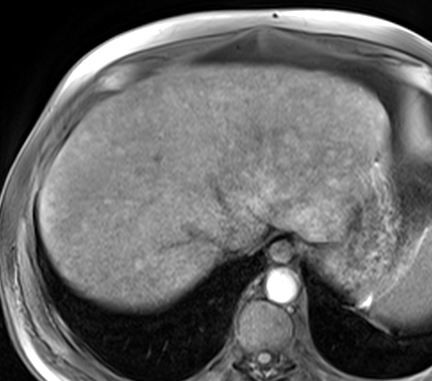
MRI abdomen, liver protocol with an extracellular gadolinium agent, six axial images at one level of the liver.
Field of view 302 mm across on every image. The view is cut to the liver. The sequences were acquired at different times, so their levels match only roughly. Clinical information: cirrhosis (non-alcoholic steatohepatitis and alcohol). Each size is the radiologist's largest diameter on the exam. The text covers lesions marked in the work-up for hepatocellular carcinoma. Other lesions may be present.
1. Pre-contrast T1 with fat suppression. The lesion of 2.8 cm in segment 2 has no correlate on pre-contrast T1.
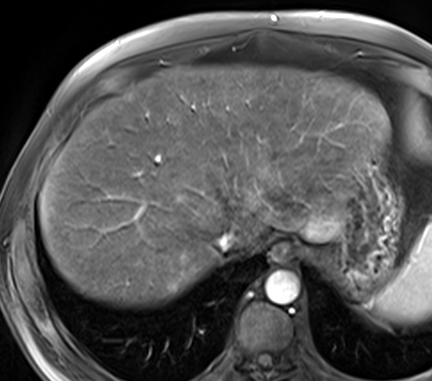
2. Arterial phase T1 with fat suppression. The lesion enhances more than the liver in the arterial phase.
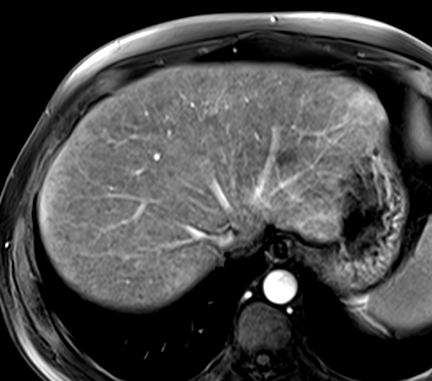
3. Fat-suppressed T1, portal venous phase. The lesion is about isointense to the liver in the portal venous phase and is bordered by an enhancing capsule.
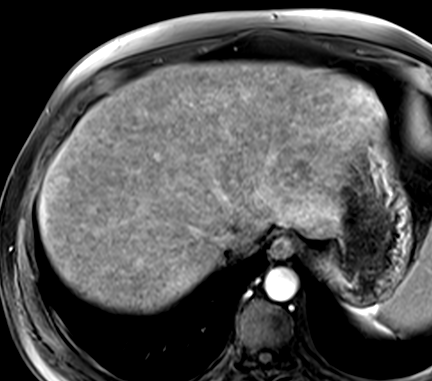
4. Fat-suppressed T1, delayed phase. The lesion washes out in the delayed phase.
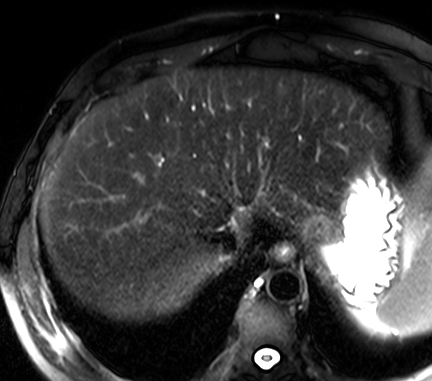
5. T2 fat-sat. The lesion is hyperintense on T2.
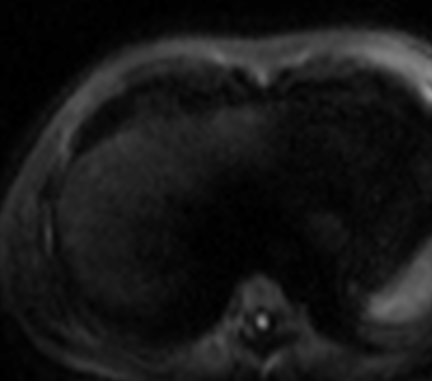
6. DWI at high b-value (b = 800). The lesion is markedly hyperintense on high b-value diffusion.
IMPRESSION: 2.8 cm lesion in segment 2. Major LI-RADS features recorded: arterial phase hyperenhancement, washout and an enhancing capsule. LI-RADS LR-5. Diagnosed as hepatocellular carcinoma on imaging.